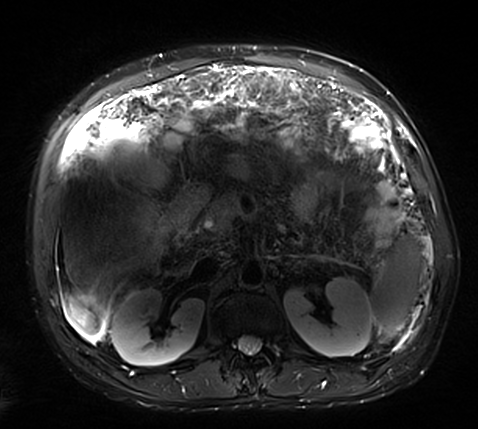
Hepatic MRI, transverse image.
T2 fat-sat.
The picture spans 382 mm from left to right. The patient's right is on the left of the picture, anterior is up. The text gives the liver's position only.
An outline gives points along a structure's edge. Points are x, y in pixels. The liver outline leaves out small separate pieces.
Liver outline: 76,180 104,181 108,183 134,205 136,208 137,220 139,222 139,236 131,249 114,255 107,260 87,282 83,283 76,283 71,277 62,241 63,201 70,184.